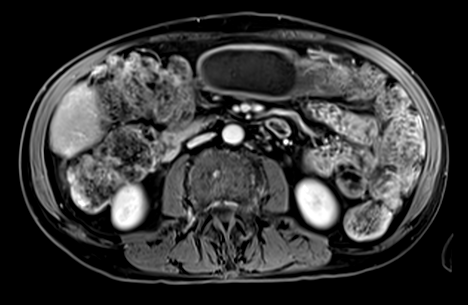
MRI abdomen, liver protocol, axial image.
Fat-suppressed T1, delayed phase.
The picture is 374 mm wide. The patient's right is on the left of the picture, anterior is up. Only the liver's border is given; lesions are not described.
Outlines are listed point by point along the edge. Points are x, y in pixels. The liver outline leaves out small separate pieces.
The liver's border passes through 87,83 102,102 105,111 104,116 99,124 96,134 80,151 75,153 64,153 57,147 54,140 54,125 62,110 62,105 65,99 76,87.